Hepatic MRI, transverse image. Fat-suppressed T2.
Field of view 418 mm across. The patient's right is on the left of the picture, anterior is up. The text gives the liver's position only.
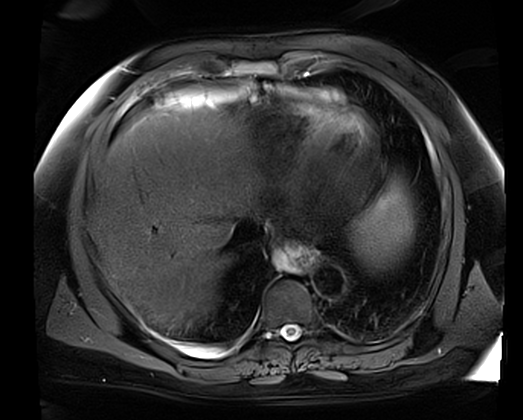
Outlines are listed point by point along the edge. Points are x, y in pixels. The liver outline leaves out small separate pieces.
Liver outline: 194,111 208,111 227,118 238,119 257,165 258,202 248,213 239,216 234,221 231,235 219,247 219,254 221,256 231,255 232,263 223,276 219,291 212,304 190,316 185,316 183,318 168,318 157,313 149,312 137,305 124,293 124,290 110,270 107,258 102,250 101,234 98,226 98,194 107,159 113,148 127,131 142,122 158,118 168,113 191,113.